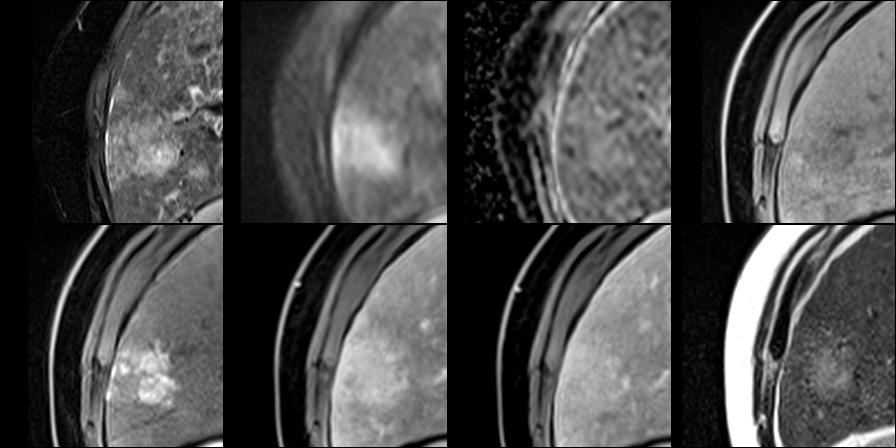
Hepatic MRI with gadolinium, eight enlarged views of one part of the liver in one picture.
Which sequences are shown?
Top row, left to right: fat-suppressed T2; high-b DWI; ADC map; pre-contrast T1. Bottom row: arterial phase; portal venous phase; delayed phase; T2 HASTE.
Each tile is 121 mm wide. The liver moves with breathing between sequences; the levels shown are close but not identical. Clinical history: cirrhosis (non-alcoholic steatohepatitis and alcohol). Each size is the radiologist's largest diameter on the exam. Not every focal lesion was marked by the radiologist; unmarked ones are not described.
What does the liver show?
There is a 63 mm observation in segments V, VI, VII and VIII. It is brighter than the liver on T2. It is hyperintense on high b-value diffusion. It is visible on the ADC map. It enhances more than the liver in the arterial phase. It remains hyperintense to the liver in the portal venous phase without washout and has no enhancing capsule. It stays brighter than the liver in the delayed phase (no washout). It has no correlate on pre-contrast T1.
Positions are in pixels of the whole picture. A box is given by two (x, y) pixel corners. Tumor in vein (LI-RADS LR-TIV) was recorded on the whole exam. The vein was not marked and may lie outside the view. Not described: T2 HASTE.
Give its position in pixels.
Position of the observation on the arterial phase tile: (107, 316)-(178, 411).
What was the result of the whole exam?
63 mm observation in segments V, VI, VII and VIII. Also recorded: mosaic architecture. Tissue diagnosis: HCC.